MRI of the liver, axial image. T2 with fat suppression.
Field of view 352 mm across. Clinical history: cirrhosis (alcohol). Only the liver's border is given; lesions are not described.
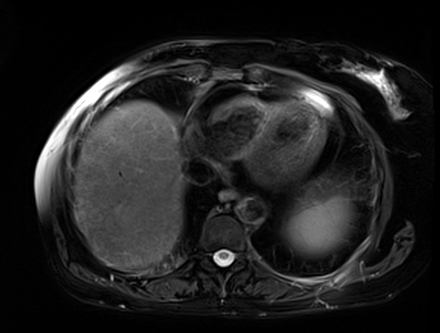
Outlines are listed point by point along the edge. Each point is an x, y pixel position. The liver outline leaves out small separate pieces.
Liver outline: (130, 102) (145, 102) (153, 104) (170, 119) (170, 123) (173, 127) (173, 132) (178, 143) (179, 176) (181, 178) (182, 185) (181, 224) (179, 226) (178, 238) (173, 248) (164, 257) (156, 263) (143, 268) (125, 268) (106, 260) (95, 248) (84, 231) (80, 216) (80, 208) (77, 202) (77, 180) (78, 170) (80, 168) (80, 159) (90, 134) (93, 129) (116, 107).